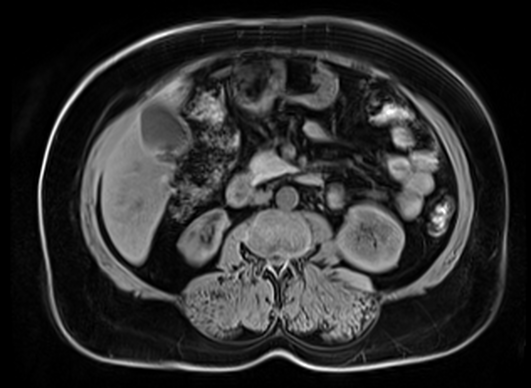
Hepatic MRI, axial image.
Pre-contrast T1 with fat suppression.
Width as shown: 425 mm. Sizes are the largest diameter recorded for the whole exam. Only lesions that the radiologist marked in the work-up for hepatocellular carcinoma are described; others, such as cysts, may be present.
There is an 18 mm segment V nodule. It is about isointense to the liver on pre-contrast T1. This slice passes off its center. Reading of the full exam: LI-RADS LR-5. HCC by imaging criteria.